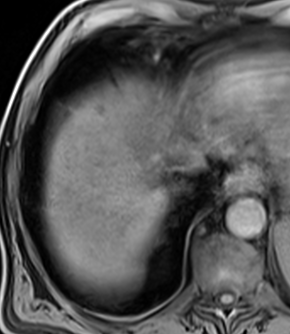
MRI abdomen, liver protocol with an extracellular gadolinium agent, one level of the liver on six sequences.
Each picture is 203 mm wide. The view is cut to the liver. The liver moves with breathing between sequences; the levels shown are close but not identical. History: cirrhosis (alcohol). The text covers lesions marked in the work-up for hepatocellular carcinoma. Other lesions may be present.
1. Pre-contrast T1 with fat suppression. The 9 mm lesion in segment 8 is not visible on pre-contrast T1.
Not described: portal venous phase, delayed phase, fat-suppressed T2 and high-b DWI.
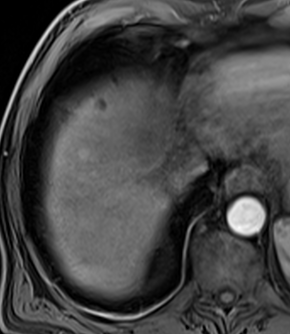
2. Fat-suppressed T1, arterial phase. The lesion enhances more than the liver in the arterial phase.
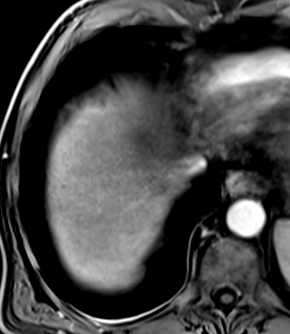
3. Portal venous phase T1 with fat suppression.
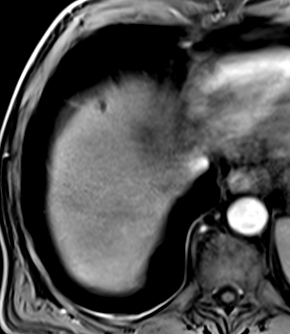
4. Delayed phase T1 with fat suppression.
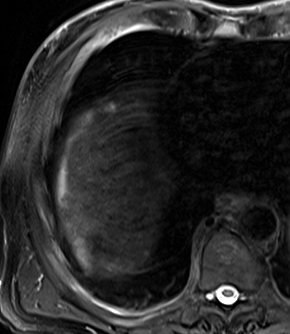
5. Fat-suppressed T2.
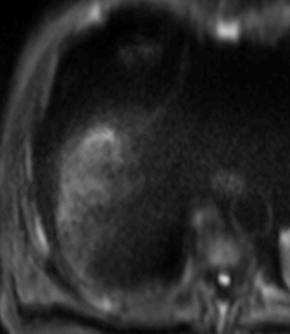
6. Diffusion-weighted, high b-value, b600.
LI-RADS category LR-4 (probably HCC). Recorded as a presumed dysplastic nodule; not diagnosed as HCC.